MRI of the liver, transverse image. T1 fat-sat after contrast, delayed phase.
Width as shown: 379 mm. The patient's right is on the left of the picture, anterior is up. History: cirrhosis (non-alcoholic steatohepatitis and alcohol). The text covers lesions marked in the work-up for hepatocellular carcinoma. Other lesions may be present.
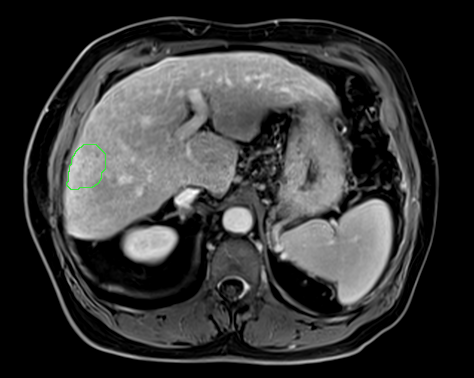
Description: Lesion of 63 mm in segments V, VI, VII and VIII. It does not wash out in the delayed phase and has no enhancing capsule. It is cut away from its widest part here.
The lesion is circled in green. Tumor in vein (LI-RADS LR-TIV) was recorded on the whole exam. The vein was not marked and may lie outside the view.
IMPRESSION: Tissue diagnosis: HCC.